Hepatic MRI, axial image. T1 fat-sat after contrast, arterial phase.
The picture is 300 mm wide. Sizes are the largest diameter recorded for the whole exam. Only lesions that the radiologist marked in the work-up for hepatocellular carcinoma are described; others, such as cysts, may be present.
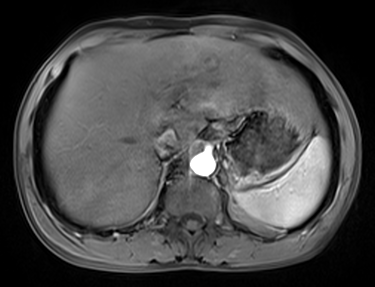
{"findings": "There is an 18 mm nodule in segment 2. It has nearly the same signal as the liver in the arterial phase. Arterial phase hyperenhancement was recorded for this lesion but is not obvious on this image.", "impression": "On the whole exam it was read as LI-RADS category LR-5 (definitely HCC). HCC by imaging criteria."}